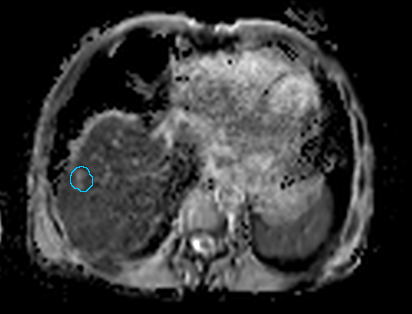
MRI of the liver, transverse image.
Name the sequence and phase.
ADC map.
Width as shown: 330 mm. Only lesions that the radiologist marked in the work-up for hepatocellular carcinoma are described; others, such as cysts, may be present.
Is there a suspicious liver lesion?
A nodule of 12 mm in segment 7 is seen. It is bright on the ADC map.
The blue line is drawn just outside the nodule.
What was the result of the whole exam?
Reading of the full exam: LI-RADS category LR-4 (probably HCC). The radiologist's working diagnosis was a dysplastic nodule.